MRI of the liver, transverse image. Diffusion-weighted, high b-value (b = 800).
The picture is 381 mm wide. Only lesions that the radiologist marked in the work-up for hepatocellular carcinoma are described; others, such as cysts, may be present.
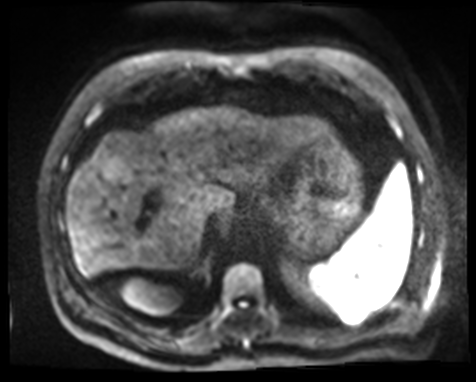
28 mm segment 8 lesion. It is brighter than the liver on high b-value diffusion.
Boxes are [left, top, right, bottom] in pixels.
Position of the lesion: [104, 156, 131, 184]. Reading of the full exam: LR-5 (definitely HCC). Diagnosed as hepatocellular carcinoma on imaging.